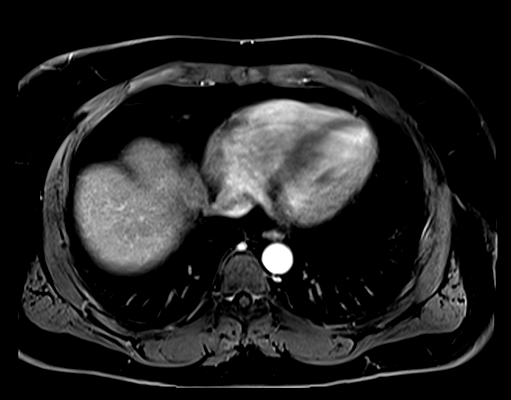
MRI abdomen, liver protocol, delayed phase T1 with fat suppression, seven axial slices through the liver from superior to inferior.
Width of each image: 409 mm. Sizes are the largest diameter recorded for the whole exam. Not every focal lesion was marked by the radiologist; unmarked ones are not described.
(1/7)
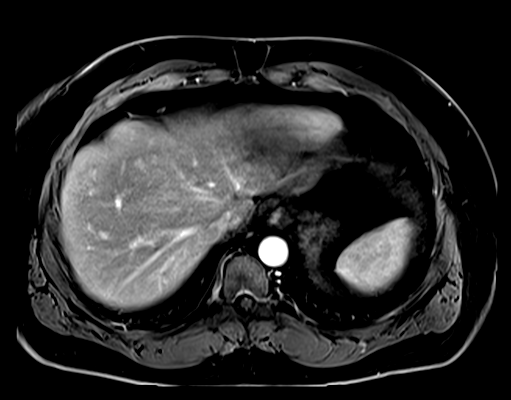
(2/7)
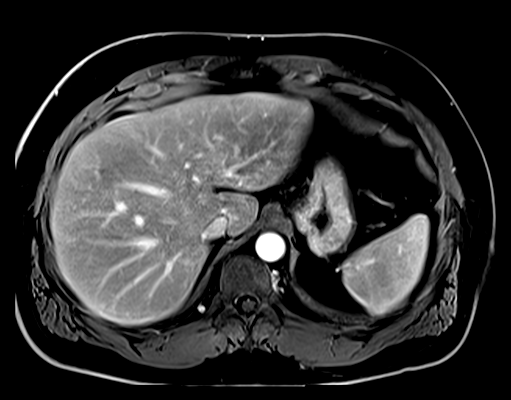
(3/7)
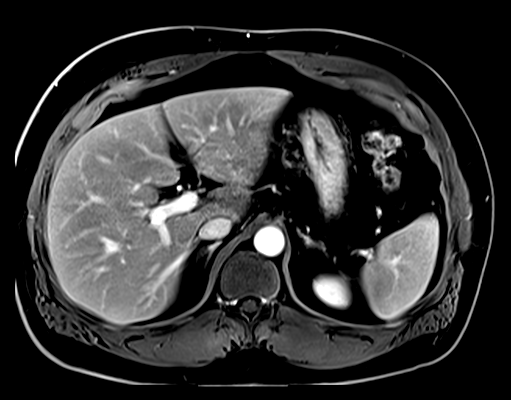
(4/7)
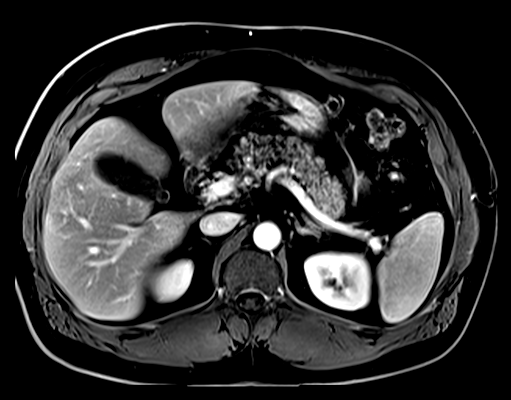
(5/7)
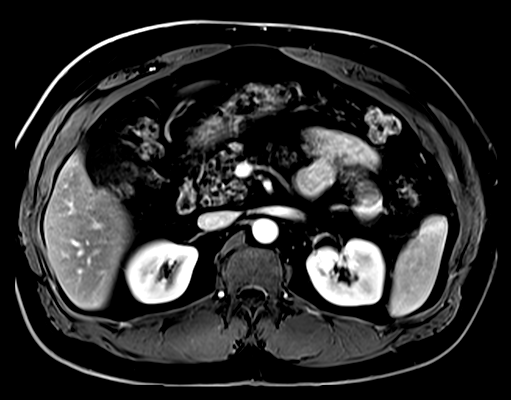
(6/7)
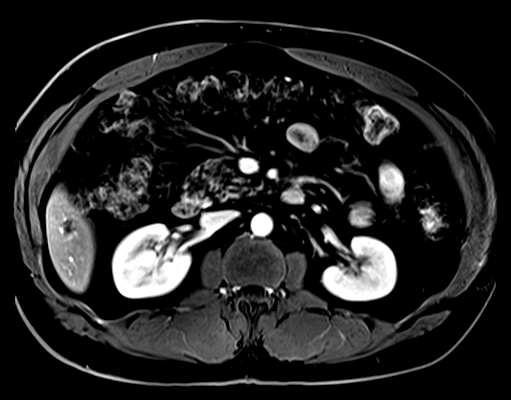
(7/7)
No hepatocellular carcinoma was diagnosed in this patient. No cirrhosis was recorded.